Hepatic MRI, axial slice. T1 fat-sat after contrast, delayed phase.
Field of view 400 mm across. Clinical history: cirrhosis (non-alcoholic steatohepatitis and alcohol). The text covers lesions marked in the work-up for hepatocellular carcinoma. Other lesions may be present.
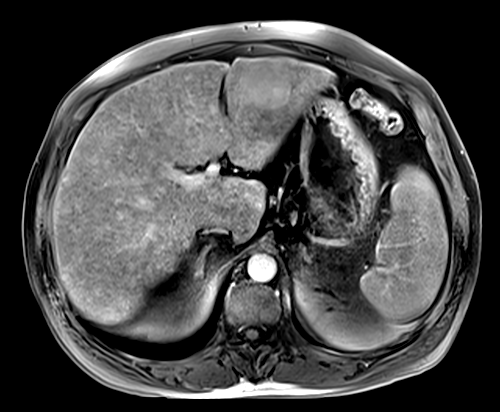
{"findings": "42 mm segment III lesion. It is brighter than the liver in the delayed phase. The radiologist also recorded an enhancing capsule in the delayed phase. Washout in the delayed phase was recorded for this lesion but is not obvious on this image.",
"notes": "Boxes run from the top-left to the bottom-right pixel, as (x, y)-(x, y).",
"position": "Position of the lesion: (248, 71)-(289, 107).", "impression": "With all sequences, the radiologist's category is LI-RADS category LR-5 (definitely HCC). HCC by imaging criteria."}